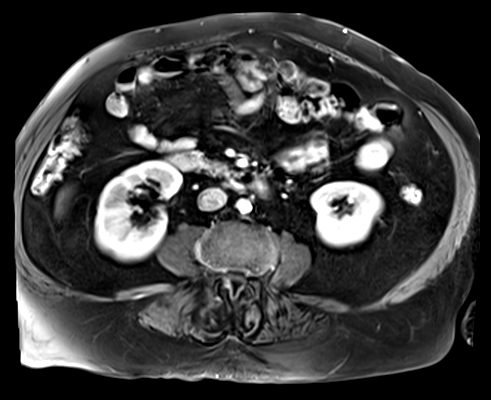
Liver MRI, axial slice.
Portal venous phase T1 with fat suppression.
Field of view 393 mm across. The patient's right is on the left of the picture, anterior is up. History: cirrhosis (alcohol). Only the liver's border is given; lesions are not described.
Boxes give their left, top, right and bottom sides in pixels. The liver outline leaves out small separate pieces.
The liver lies within left=56, top=182, right=75, bottom=220.